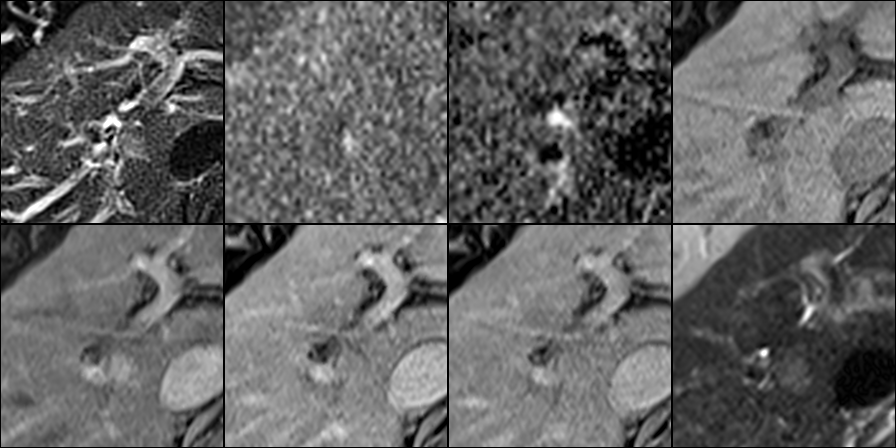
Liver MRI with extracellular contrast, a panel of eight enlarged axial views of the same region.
Tiles from left to right. Upper row: fat-suppressed T2; high-b DWI; ADC map; pre-contrast T1. Lower row: arterial phase; portal venous phase; delayed phase; T2 HASTE.
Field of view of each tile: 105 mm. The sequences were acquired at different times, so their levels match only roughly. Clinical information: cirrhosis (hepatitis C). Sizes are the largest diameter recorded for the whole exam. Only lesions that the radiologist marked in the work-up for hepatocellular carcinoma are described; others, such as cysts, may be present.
Description: A 2.1 cm lesion in segment 6 is seen. It is mildly hyperintense on T2. It enhances more than the liver in the arterial phase. It is partly darker than the liver in the portal venous phase (subtle washout). It is partly darker than the liver in the delayed phase (subtle washout) and is bordered by an enhancing capsule. It is not visible on pre-contrast T1.
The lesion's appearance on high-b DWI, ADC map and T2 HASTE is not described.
Impression: 2.1 cm segment 6 lesion. Major LI-RADS features recorded: arterial phase hyperenhancement, washout and an enhancing capsule. LR-5 (definitely HCC). Biopsy: well differentiated hepatocellular carcinoma.